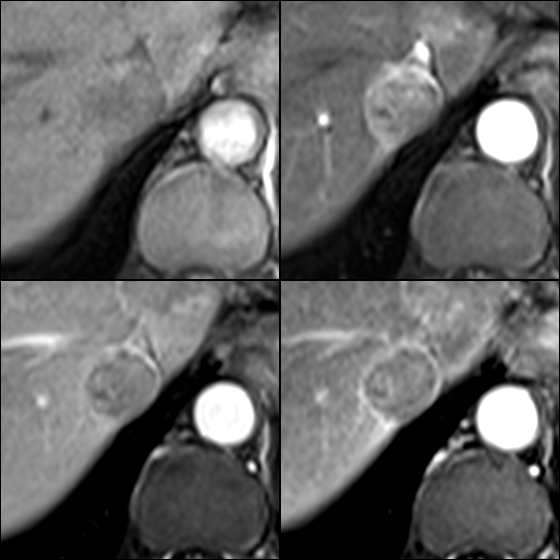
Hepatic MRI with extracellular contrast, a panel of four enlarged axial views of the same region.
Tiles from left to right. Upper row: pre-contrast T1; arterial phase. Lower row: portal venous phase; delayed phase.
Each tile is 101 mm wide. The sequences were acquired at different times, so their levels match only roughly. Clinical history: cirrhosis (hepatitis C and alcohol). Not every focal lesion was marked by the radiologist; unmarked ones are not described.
A 32 mm lesion in segment 7 is seen. It has low signal on pre-contrast T1. It enhances more than the liver in the arterial phase. It shows washout in the portal venous phase. It is darker than the liver in the delayed phase (washout) and has an enhancing capsule.
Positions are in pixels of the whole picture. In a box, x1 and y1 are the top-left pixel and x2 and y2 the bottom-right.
On the arterial phase tile, the lesion lies within x1=365 y1=65 x2=441 y2=150. LI-RADS category LR-5 (definitely HCC). Biopsy: moderately differentiated hepatocellular carcinoma.